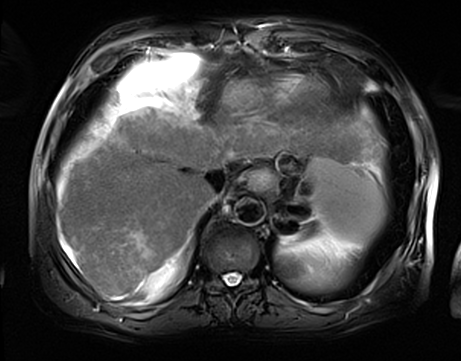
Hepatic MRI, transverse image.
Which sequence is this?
Fat-suppressed T2.
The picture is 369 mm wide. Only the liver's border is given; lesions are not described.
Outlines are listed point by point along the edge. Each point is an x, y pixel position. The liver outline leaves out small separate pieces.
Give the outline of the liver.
The outline of the liver runs through (143, 108) (152, 108) (169, 120) (202, 131) (292, 129) (311, 134) (344, 132) (357, 142) (358, 151) (349, 162) (345, 162) (321, 152) (301, 157) (290, 149) (284, 149) (276, 155) (249, 155) (231, 160) (220, 168) (207, 168) (201, 174) (201, 178) (209, 187) (210, 195) (189, 215) (183, 236) (171, 249) (166, 259) (156, 267) (148, 268) (137, 274) (125, 288) (110, 290) (94, 282) (80, 265) (77, 252) (71, 245) (65, 230) (64, 213) (68, 207) (71, 178) (79, 163) (87, 159) (108, 138) (119, 118) (136, 109).